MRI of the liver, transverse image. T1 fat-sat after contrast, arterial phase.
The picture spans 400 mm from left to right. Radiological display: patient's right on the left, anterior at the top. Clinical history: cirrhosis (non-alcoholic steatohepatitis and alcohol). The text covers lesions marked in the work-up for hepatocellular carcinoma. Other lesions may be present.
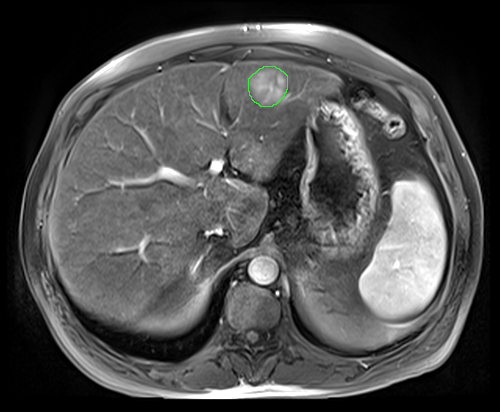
Description: This image shows a 42 mm segment 3 mass. It is hyperenhancing in the arterial phase. This slice passes off its center.
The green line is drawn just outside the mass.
Conclusion: With all sequences, the radiologist's category is LI-RADS category LR-5 (definitely HCC). HCC by imaging criteria.